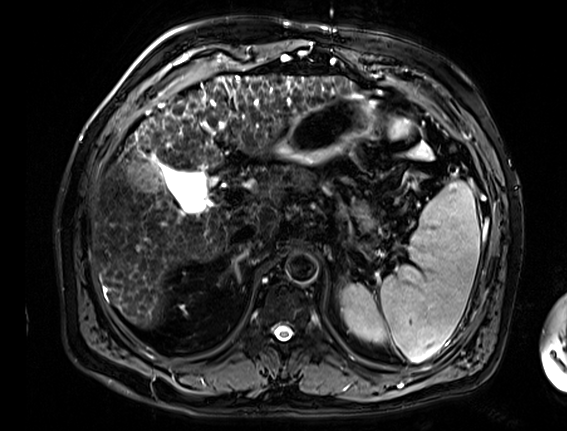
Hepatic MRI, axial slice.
T2 with fat suppression.
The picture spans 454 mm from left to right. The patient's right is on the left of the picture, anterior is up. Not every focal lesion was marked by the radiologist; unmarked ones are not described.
FINDINGS: This image shows a 4.8 cm segment 5 lesion. It is mildly hyperintense on T2. This slice passes off its center.
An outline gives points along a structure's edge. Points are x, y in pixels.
Outline of the lesion: 133,161 152,162 157,166 164,180 164,186 160,191 155,193 145,193 133,188 129,184 127,180 127,170 128,166.
Impression: Reading of the full exam: LR-5, definitely HCC. Tissue diagnosis: well differentiated HCC.